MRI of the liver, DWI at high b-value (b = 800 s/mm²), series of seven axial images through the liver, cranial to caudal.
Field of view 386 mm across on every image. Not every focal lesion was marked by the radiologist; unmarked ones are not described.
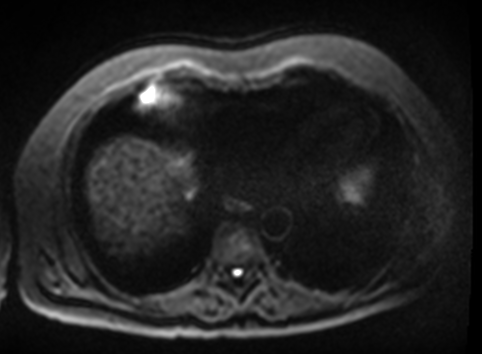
(1/7)
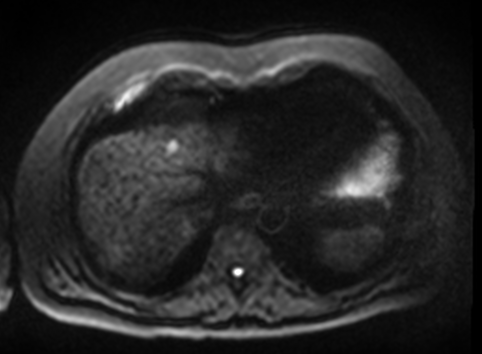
(2/7) A 12 mm segment IV observation is hyperintense on high b-value diffusion.
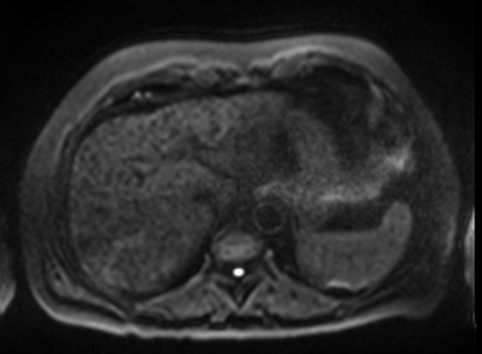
(3/7)
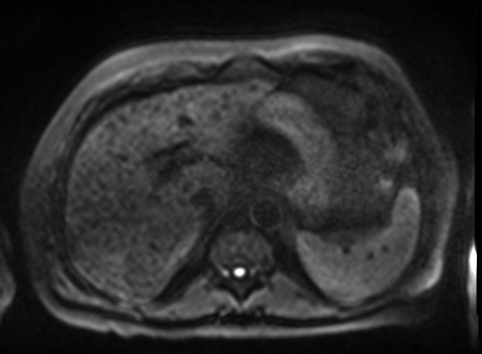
(4/7)
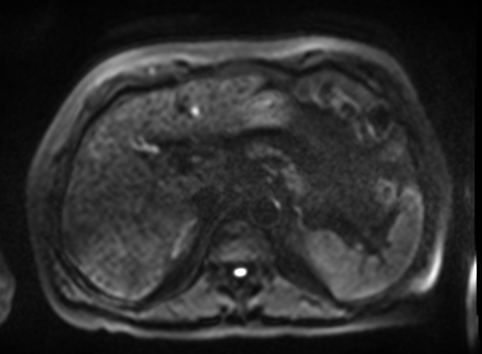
(5/7) A 10 mm segment III observation is markedly hyperintense on high b-value diffusion.
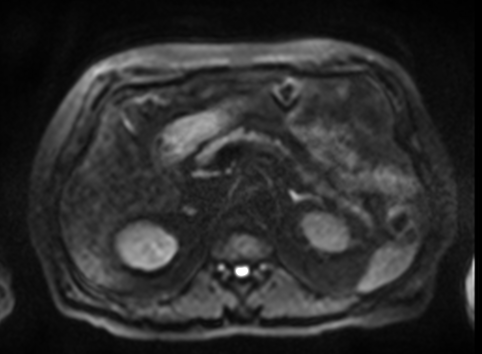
(6/7)
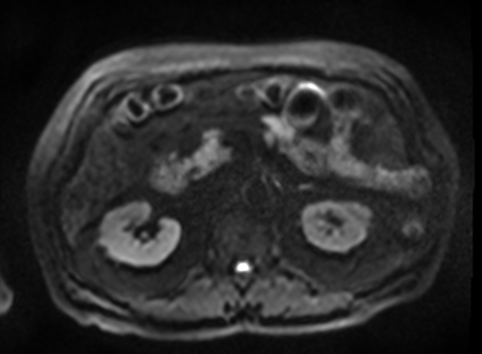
(7/7)
Description: The 9 mm observation in segment VIII has no correlate on high b-value diffusion.
Summary: Marked on the whole exam (three): 12 mm observation in segment IV, LR-5, HCC by imaging; 10 mm observation in segment III, LR-5, HCC by imaging; 9 mm observation in segment VIII, LR-3, presumed dysplastic nodule. Multiple tumors, early stage by the Barcelona criteria. The liver is cirrhotic. The radiologist recorded extensive cirrhotic distortion, a nodular contour and varices as a sign of portal hypertension.